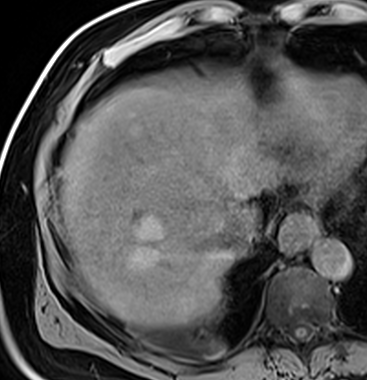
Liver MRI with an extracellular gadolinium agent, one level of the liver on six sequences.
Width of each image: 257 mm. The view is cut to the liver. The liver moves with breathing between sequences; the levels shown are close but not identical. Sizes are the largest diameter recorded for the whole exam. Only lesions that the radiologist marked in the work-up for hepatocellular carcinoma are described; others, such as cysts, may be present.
1. Unenhanced T1 fat-sat. A lesion of 26 mm in segment VIII is hyperintense on pre-contrast T1.
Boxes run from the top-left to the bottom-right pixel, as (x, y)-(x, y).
The lesion lies within (134, 215)-(164, 241).
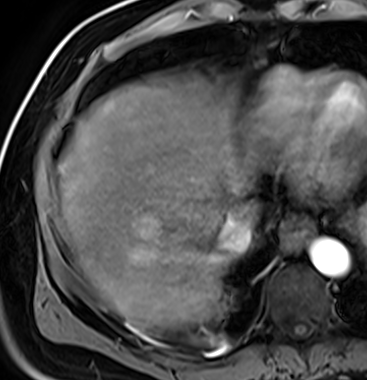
2. First of three arterial acquisitions.
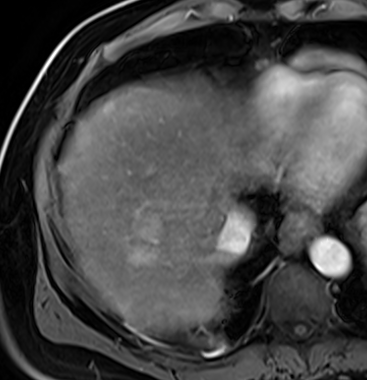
3. Second of three arterial acquisitions.
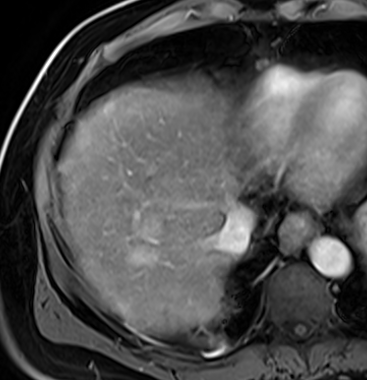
4. Arterial phase, third of three in one breath-hold. The lesion is brighter than the liver in the arterial phase. Position of the lesion: (138, 218)-(161, 239).
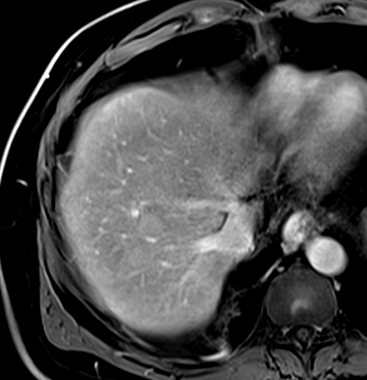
5. T1 fat-sat after contrast, portal venous phase. The lesion does not wash out in the portal venous phase and shows no capsule. The lesion lies within (139, 214)-(162, 235).
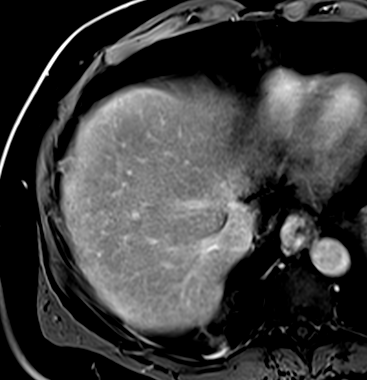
6. Delayed phase T1 with fat suppression. The lesion is not visible in the delayed phase.
{"findings": "These views pass off its widest part.", "impression": "26 mm lesion in segment VIII. Major features: arterial phase hyperenhancement. LI-RADS LR-3. The major features alone would give LR-4; the radiologist chose one step lower. Recorded as a presumed dysplastic nodule; not diagnosed as HCC."}